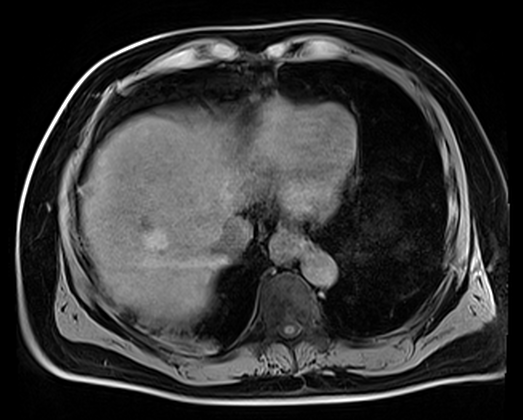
MRI of the liver, axial slice.
Fat-suppressed T1 before contrast.
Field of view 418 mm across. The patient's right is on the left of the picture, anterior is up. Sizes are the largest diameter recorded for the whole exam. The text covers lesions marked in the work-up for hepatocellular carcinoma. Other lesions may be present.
This image shows a 26 mm lesion in segment VIII. It is brighter than the liver on pre-contrast T1.
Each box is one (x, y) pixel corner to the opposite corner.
The lesion lies within (141, 229) to (166, 251).